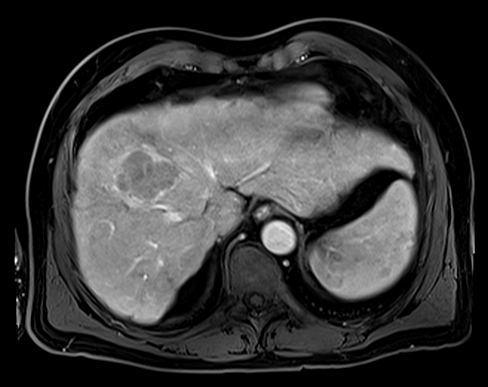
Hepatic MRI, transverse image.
Portal venous phase T1 with fat suppression.
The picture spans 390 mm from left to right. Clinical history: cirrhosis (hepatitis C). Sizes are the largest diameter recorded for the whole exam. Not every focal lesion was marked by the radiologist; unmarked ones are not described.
Description: 7.0 cm mass in segment 8. It is darker than the liver in the portal venous phase (washout) and has an enhancing capsule.
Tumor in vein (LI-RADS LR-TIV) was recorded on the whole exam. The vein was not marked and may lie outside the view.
Summary: Recorded diagnosis: HCC.